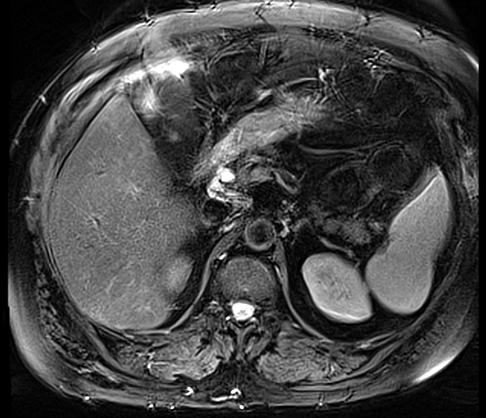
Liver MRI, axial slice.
T2 fat-sat.
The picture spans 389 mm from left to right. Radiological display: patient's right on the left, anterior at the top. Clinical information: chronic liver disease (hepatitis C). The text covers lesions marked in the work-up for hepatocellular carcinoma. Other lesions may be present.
- Impression: No hepatocellular carcinoma was diagnosed in this patient.
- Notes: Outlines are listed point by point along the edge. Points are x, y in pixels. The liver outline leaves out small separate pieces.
The outline of the liver runs through (115, 98) (120, 101) (138, 123) (153, 162) (167, 188) (169, 195) (185, 212) (182, 231) (162, 257) (158, 267) (158, 286) (164, 295) (165, 312) (161, 318) (155, 322) (149, 322) (147, 324) (109, 324) (90, 313) (90, 311) (81, 304) (69, 284) (61, 265) (54, 239) (54, 205) (64, 167).